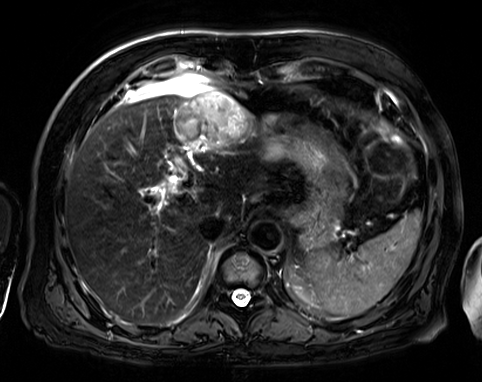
Hepatic MRI, axial image.
T2 with fat suppression.
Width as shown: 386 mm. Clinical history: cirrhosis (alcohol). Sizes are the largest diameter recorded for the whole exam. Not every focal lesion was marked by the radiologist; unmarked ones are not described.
This image shows an observation of 62 mm in segments II and III. It has high signal on T2.
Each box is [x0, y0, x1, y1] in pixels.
Bounding box of the observation: [176, 91, 254, 151].